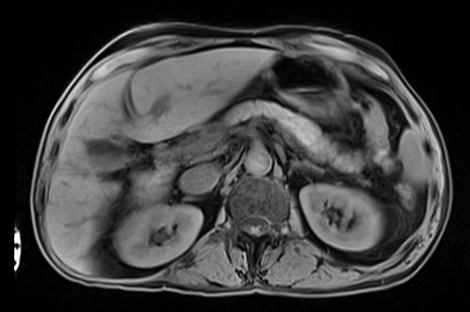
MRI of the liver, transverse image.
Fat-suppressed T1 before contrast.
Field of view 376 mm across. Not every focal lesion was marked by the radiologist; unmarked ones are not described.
No hepatocellular carcinoma was diagnosed in this patient. The liver is cirrhotic.